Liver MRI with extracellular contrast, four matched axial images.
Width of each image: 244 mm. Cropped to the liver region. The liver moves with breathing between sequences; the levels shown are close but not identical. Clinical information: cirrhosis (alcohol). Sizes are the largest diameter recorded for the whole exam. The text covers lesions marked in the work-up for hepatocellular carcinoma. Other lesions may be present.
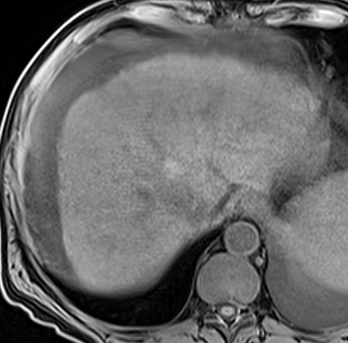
Image 1 of 4: Fat-suppressed T1 before contrast. A 24 mm nodule in segment 8 is brighter than the liver on pre-contrast T1.
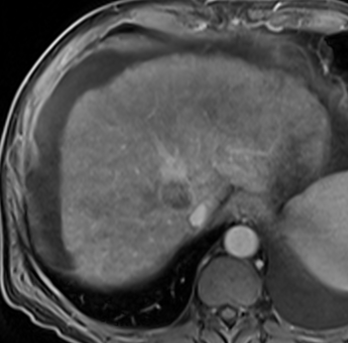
Image 2 of 4: Fat-suppressed T1, arterial phase. The 24 mm nodule in segment 8 is brighter than the liver in the arterial phase.
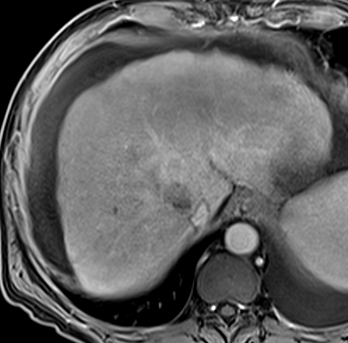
Image 3 of 4: T1 fat-sat after contrast, portal venous phase. The 24 mm nodule in segment 8 has nearly the same signal as the liver in the portal venous phase and is bordered by an enhancing capsule.
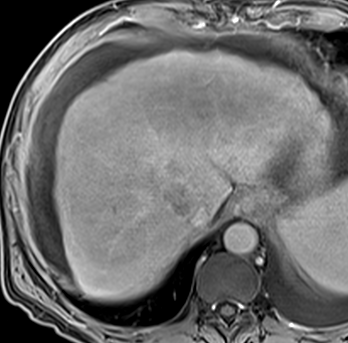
Image 4 of 4: Delayed phase T1 with fat suppression. The 24 mm nodule in segment 8 shows washout in the delayed phase.
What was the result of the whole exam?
Nodule of 24 mm in segment 8. Major LI-RADS features recorded: arterial phase hyperenhancement, washout and an enhancing capsule. LR-5 (definitely HCC). Tissue diagnosis: HCC. Also in view: a 28 mm nodule in segment 8 (LR-5, biopsy-proven HCC).